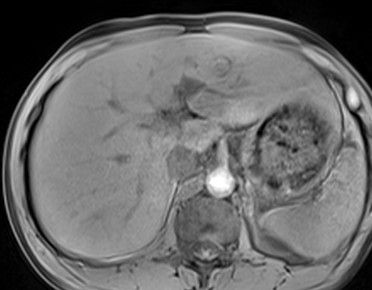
MRI of the liver with gadolinium, four matched axial images.
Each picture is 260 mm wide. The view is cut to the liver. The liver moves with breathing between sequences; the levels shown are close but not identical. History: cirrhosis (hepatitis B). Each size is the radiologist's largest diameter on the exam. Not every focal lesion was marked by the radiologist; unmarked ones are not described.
(1/4) Pre-contrast T1 with fat suppression. An 18 mm segment 2 nodule has nearly the same signal as the liver on pre-contrast T1.
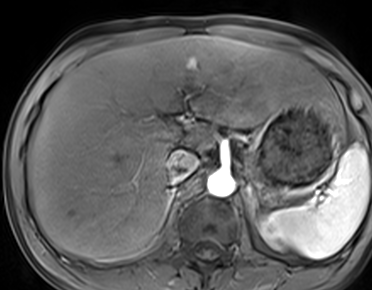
(2/4) T1 fat-sat after contrast, arterial phase. The 18 mm nodule in segment 2 is about isointense to the liver in the arterial phase.
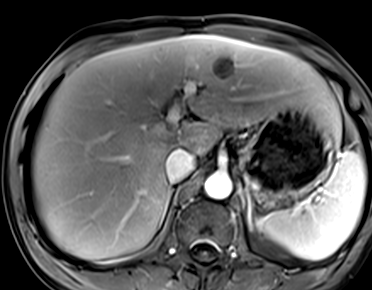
(3/4) Portal venous phase T1 with fat suppression. The 18 mm nodule in segment 2 is darker than the liver in the portal venous phase (washout).
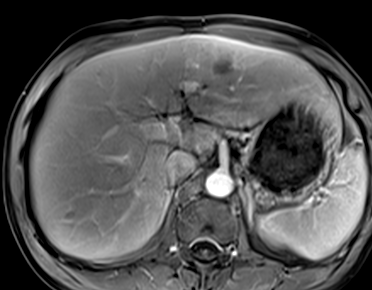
(4/4) T1 fat-sat after contrast, delayed phase. The 18 mm nodule in segment 2 shows washout in the delayed phase.
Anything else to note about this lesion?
The radiologist also recorded an enhancing capsule. Arterial phase hyperenhancement was recorded for this lesion but is not obvious on these images.
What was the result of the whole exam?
Nodule of 18 mm in segment 2. Further features on the exam: blood products in the lesion and necrosis. LR-5 (definitely HCC). HCC by imaging criteria. Also in view: a 12 mm nodule in segment 2 (LR-5, HCC by imaging).